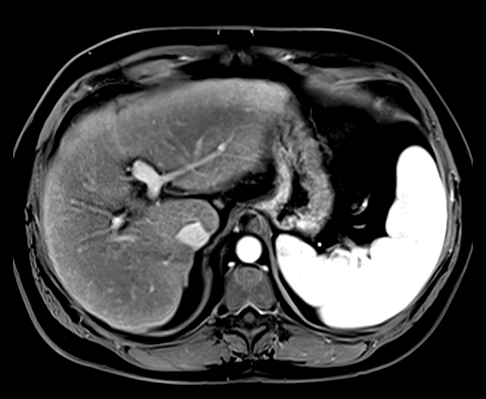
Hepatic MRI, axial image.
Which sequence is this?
Fat-suppressed T1, portal venous phase.
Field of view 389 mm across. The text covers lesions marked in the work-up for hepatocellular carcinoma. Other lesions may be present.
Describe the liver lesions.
Observation of 29 mm in segment 7. It shows subtle washout in the portal venous phase. An enhancing capsule in the portal venous phase was recorded for this lesion.
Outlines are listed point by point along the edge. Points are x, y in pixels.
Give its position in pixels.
The outline of the observation runs through 115,245 123,246 125,250 129,252 131,257 130,266 121,266 111,256 111,248.